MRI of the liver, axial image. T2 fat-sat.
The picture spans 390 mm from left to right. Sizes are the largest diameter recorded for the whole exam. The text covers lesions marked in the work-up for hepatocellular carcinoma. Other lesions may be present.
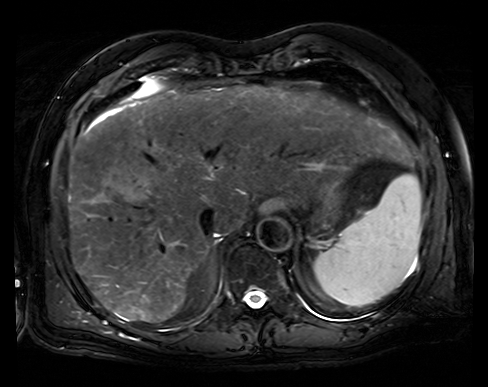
This image shows a 70 mm segment 8 lesion. It is slightly brighter than the liver on T2. It is cut away from its widest part here.
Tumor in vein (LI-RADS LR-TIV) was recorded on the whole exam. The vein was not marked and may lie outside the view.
Recorded as hepatocellular carcinoma.